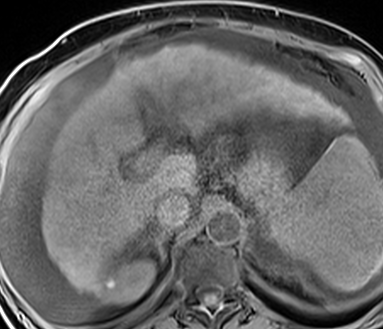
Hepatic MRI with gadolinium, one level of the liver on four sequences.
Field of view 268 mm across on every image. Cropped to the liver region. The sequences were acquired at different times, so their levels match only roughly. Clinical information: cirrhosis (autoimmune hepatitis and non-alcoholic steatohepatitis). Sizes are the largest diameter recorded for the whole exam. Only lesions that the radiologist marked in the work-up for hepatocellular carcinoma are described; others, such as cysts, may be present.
1. Pre-contrast T1 with fat suppression. The nodule of 1.5 cm in segment 6 cannot be told from the liver on pre-contrast T1.
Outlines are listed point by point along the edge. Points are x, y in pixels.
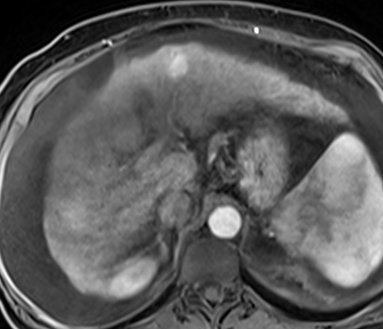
2. Arterial phase T1 with fat suppression. The nodule in segment 6 enhances more than the liver in the arterial phase. Outline of the nodule in segment 6: (75, 212) (78, 212) (81, 216) (81, 225) (73, 225) (71, 215).
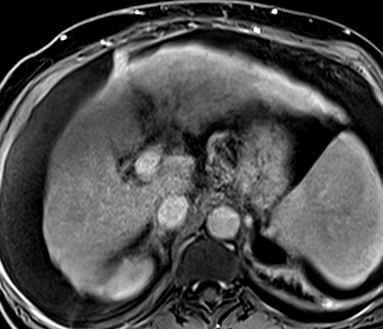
3. T1 fat-sat after contrast, portal venous phase. The nodule in segment 6 washes out in the portal venous phase and has no enhancing capsule. Outline of the nodule in segment 6: (73, 207) (81, 207) (86, 212) (83, 221) (76, 220) (69, 215) (69, 211).
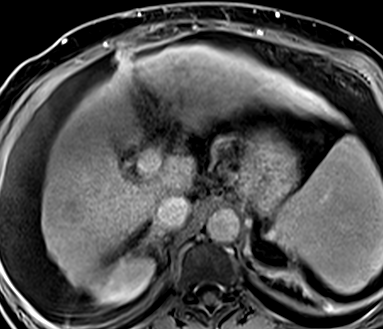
4. Fat-suppressed T1, delayed phase. The nodule in segment 6 washes out in the delayed phase. The outline of the nodule in segment 6 runs through (69, 203) (71, 203) (83, 215) (83, 218) (80, 221) (68, 221) (65, 218) (63, 211).
Major features: arterial phase hyperenhancement and washout. LI-RADS category LR-5 (definitely HCC). HCC by imaging criteria. Another marked finding is a 1.8 cm segment 3 nodule (LR-5, HCC by imaging).